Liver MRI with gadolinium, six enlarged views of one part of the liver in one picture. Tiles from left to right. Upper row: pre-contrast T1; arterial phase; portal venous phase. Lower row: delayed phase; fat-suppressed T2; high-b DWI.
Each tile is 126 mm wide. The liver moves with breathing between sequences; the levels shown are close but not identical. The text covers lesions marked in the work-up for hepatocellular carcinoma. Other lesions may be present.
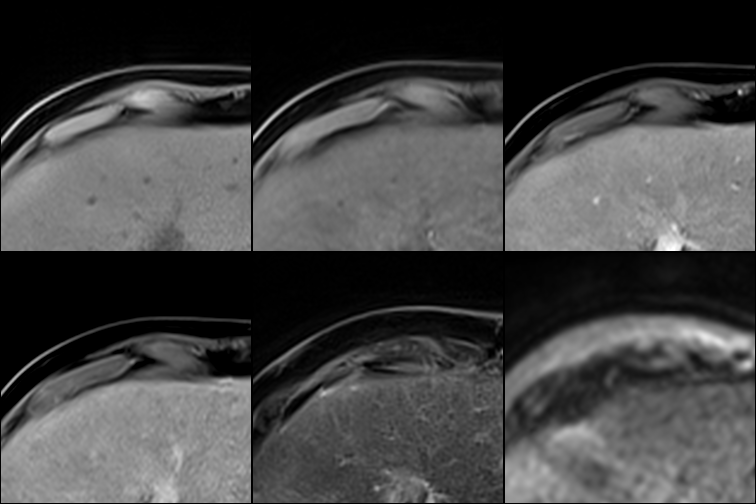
Summary: No HCC was found on this exam. Background: cirrhosis.